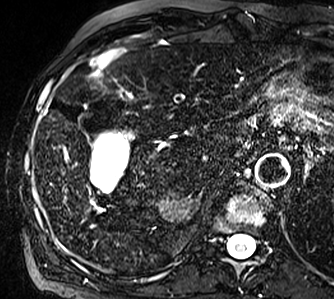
Hepatic MRI with an extracellular gadolinium agent, six axial images at one level of the liver.
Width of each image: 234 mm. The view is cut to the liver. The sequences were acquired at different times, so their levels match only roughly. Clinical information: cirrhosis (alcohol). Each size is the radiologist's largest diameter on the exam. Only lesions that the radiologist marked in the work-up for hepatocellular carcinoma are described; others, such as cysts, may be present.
(1/6) T2 with fat suppression.
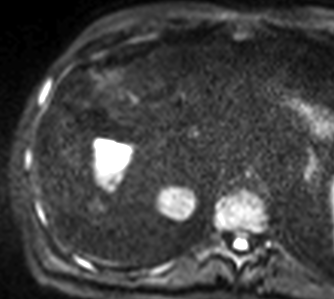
(2/6) DWI at high b-value, b600.
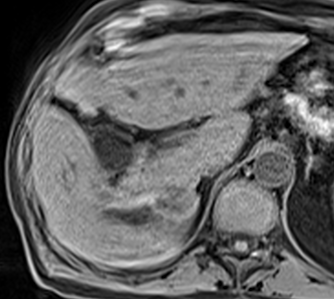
(3/6) Pre-contrast T1 with fat suppression. A 35 mm segment 7 mass is darker than the liver on pre-contrast T1.
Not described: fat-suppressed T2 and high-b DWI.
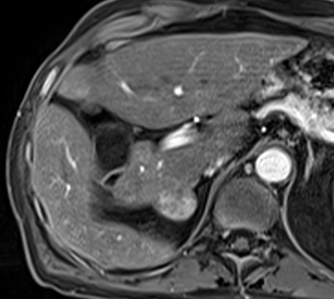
(4/6) Arterial phase T1 with fat suppression. The mass shows arterial phase hyperenhancement.
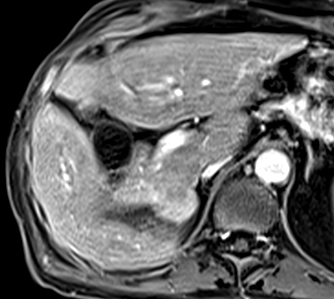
(5/6) Fat-suppressed T1, portal venous phase. The mass is brighter than the liver in the portal venous phase.
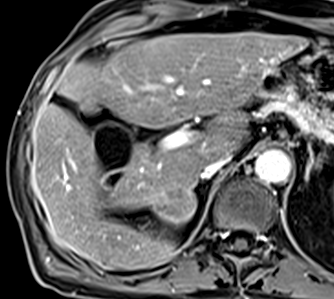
(6/6) Fat-suppressed T1, delayed phase. The mass is about isointense to the liver in the delayed phase and has an enhancing capsule.
Washout was recorded for this lesion and is subtle at most on these images. It is cut away from its widest part on these views. Also recorded: fat in the lesion. LI-RADS category LR-5 (definitely HCC). Tissue diagnosis: well differentiated HCC.